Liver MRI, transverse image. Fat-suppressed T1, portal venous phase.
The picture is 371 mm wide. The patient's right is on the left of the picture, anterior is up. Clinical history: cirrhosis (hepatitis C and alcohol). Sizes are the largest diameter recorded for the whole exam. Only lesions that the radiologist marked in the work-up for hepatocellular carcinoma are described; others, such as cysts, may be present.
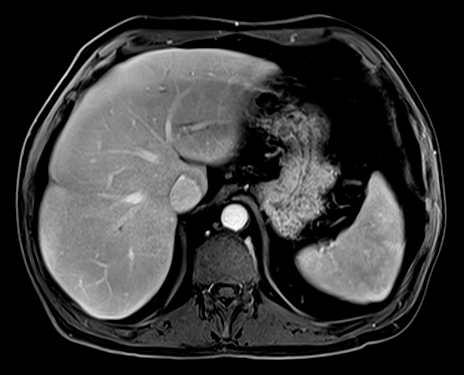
IMPRESSION: This patient had no HCC.